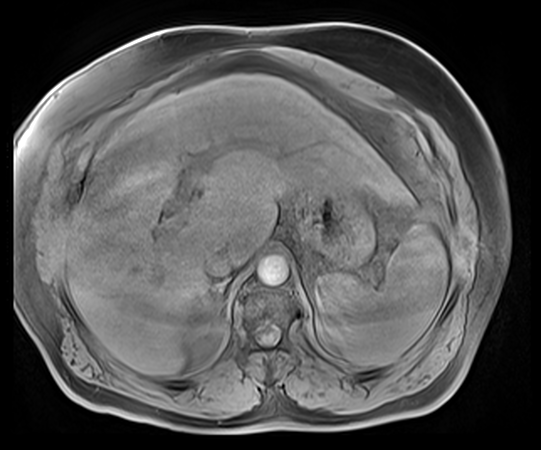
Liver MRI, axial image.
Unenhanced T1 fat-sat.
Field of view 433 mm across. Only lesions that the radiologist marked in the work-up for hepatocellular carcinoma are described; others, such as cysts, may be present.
IMPRESSION: No HCC was found on this exam. The liver is cirrhotic.